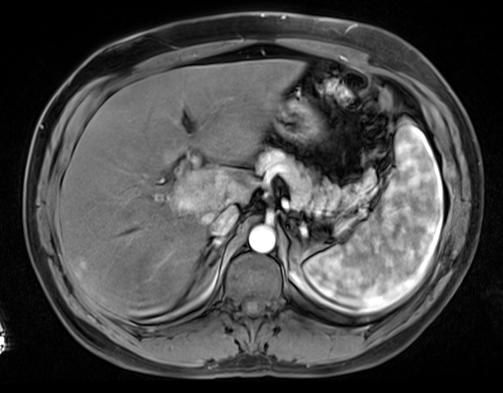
MRI of the liver, transverse image.
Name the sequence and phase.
T1 fat-sat after contrast, arterial phase.
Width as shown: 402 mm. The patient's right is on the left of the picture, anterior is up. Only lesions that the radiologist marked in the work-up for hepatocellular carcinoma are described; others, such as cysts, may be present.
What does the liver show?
This image shows a lesion of 19 mm in segment VII. It is hyperenhancing in the arterial phase. There is a 70 mm segment I lesion. It shows arterial phase hyperenhancement.
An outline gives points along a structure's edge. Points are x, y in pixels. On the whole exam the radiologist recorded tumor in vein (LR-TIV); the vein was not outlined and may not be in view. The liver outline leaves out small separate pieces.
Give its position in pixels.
Outline of the lesion in segment VII: 81,257 85,258 85,269 84,273 78,281 73,275 72,269 76,266 77,260. The outline of the lesion in segment I runs through 202,168 218,168 244,185 249,190 249,202 243,206 237,201 227,204 208,224 197,215 179,217 172,213 169,200 175,183.
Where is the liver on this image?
The liver's border passes through 273,61 302,63 303,66 275,99 269,111 266,123 255,144 249,164 236,164 231,162 217,163 218,166 241,168 246,172 253,172 253,183 255,185 251,196 243,204 239,202 230,204 205,226 204,238 199,248 191,274 177,296 169,303 145,313 127,313 112,308 97,300 73,278 69,260 66,255 63,232 60,227 60,213 62,210 63,191 71,164 86,132 100,111 119,93 139,85 148,79 167,73 191,68 203,68 205,66 234,66.